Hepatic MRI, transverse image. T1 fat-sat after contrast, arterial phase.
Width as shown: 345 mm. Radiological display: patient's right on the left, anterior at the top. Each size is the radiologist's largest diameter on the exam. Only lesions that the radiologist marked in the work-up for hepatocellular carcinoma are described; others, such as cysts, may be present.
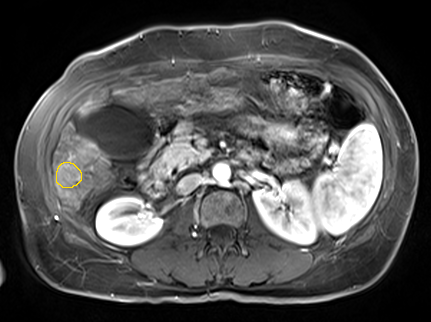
There is a 21 mm lesion in segment 6. It is hyperintense in the arterial phase.
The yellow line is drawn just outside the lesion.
Reading of the full exam: LI-RADS LR-5. Diagnosed as hepatocellular carcinoma on imaging.